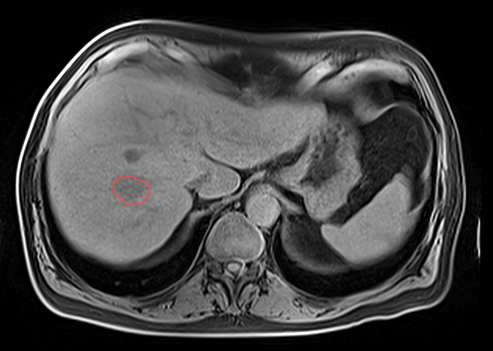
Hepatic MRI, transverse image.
Fat-suppressed T1 before contrast.
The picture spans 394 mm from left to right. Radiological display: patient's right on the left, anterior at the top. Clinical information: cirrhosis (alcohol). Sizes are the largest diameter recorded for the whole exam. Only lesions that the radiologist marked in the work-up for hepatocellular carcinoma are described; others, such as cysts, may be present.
- Findings: There is a 3.0 cm segment 7 mass. It has low signal on pre-contrast T1.
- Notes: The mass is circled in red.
- Impression: On the whole exam it was read as LR-5, definitely HCC. Biopsy showed poorly differentiated hepatocellular carcinoma.